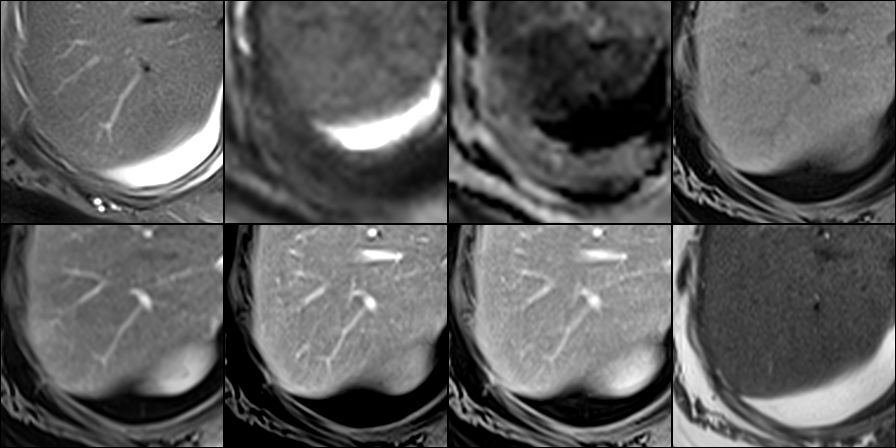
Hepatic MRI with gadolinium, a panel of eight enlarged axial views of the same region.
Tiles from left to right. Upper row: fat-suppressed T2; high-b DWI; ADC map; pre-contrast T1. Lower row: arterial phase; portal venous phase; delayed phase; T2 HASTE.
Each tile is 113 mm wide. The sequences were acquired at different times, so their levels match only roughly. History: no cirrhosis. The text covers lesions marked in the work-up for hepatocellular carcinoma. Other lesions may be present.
No hepatocellular carcinoma was diagnosed in this patient.